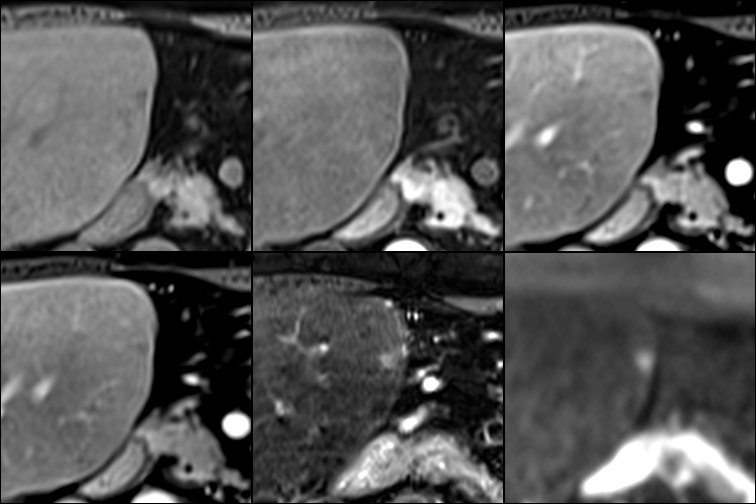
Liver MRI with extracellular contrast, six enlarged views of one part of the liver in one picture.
Tiles from left to right. Upper row: pre-contrast T1; arterial phase; portal venous phase. Lower row: delayed phase; fat-suppressed T2; high-b DWI.
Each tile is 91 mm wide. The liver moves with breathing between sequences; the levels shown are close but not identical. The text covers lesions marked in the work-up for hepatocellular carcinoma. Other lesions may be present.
- Impression: No hepatocellular carcinoma was diagnosed in this patient. The liver is cirrhotic.